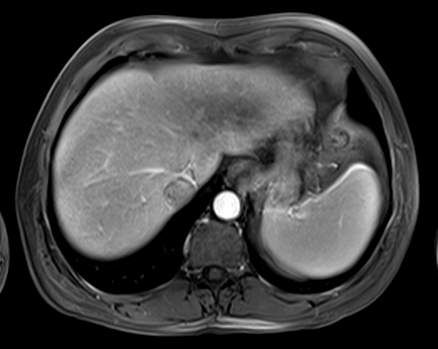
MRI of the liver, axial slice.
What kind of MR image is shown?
Portal venous phase T1 with fat suppression.
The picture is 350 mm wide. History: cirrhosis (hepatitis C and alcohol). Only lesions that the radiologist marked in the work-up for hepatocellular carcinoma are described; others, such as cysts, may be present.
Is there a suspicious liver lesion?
There is a 32 mm segment 7 observation. It is darker than the liver in the portal venous phase (washout). An enhancing capsule in the portal venous phase was recorded for this lesion.
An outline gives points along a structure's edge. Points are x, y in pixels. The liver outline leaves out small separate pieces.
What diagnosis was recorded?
Reading of the full exam: LR-5 (definitely HCC). Tissue diagnosis: moderately differentiated HCC.
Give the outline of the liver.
Liver outline: (138, 65) (143, 67) (150, 67) (152, 65) (176, 65) (178, 67) (193, 67) (195, 69) (229, 67) (231, 69) (275, 70) (277, 72) (288, 74) (303, 83) (311, 97) (311, 106) (313, 109) (304, 123) (282, 123) (264, 140) (262, 140) (254, 150) (249, 150) (247, 152) (229, 150) (220, 153) (217, 157) (217, 163) (214, 170) (202, 185) (196, 189) (188, 199) (170, 212) (139, 246) (130, 249) (123, 254) (119, 254) (118, 256) (94, 256) (84, 251) (69, 236) (62, 224) (59, 201) (55, 191) (55, 183) (57, 182) (57, 155) (60, 143) (67, 133) (67, 129) (75, 120) (82, 104) (92, 91) (116, 72) (122, 69) (132, 69).